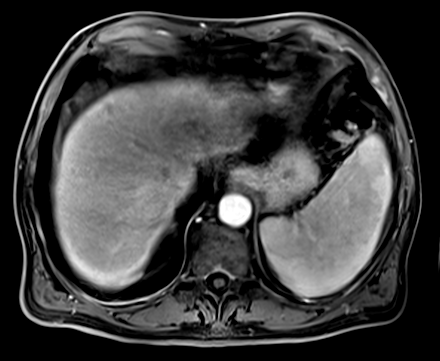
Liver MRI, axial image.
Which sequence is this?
T1 fat-sat after contrast, portal venous phase.
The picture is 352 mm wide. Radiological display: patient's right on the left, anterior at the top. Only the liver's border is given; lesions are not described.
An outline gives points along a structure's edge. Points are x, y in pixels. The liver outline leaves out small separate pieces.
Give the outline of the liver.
The liver's border passes through (144, 90) (177, 93) (200, 106) (205, 112) (202, 120) (187, 136) (178, 150) (172, 153) (162, 163) (162, 190) (137, 234) (129, 243) (120, 248) (102, 249) (87, 240) (69, 210) (68, 196) (66, 194) (66, 172) (68, 170) (69, 147) (83, 121) (90, 112) (102, 102) (105, 105) (114, 105) (120, 96).